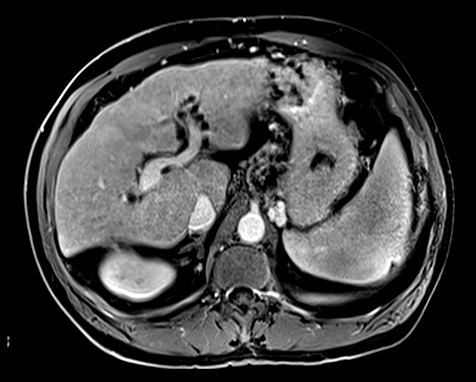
MRI abdomen, liver protocol, transverse image.
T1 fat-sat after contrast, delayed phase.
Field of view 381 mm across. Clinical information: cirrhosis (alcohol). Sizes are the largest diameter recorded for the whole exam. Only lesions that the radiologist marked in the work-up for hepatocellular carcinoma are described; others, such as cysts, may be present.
A lesion of 28 mm in segment 8 is seen. It shows no washout in the delayed phase. This slice passes off its center. The radiologist also recorded an enhancing capsule in the delayed phase. With all sequences, the radiologist's category is LR-5 (definitely HCC). Diagnosed as hepatocellular carcinoma on imaging.